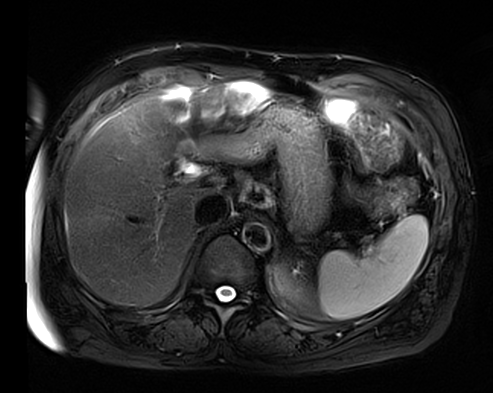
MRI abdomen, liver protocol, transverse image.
T2 with fat suppression.
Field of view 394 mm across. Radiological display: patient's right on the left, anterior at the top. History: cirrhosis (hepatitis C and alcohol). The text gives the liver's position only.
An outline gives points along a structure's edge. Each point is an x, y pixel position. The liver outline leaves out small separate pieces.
Liver outline: 151,98 156,98 161,103 163,117 166,123 174,131 174,144 162,171 163,182 172,190 185,188 187,190 210,190 211,192 197,200 192,205 195,231 189,248 184,254 183,260 180,264 180,274 178,279 171,289 165,295 155,300 142,303 123,303 116,300 109,300 99,294 79,274 73,263 71,258 71,236 70,229 68,227 70,179 74,163 80,151 86,142 101,127 129,106.